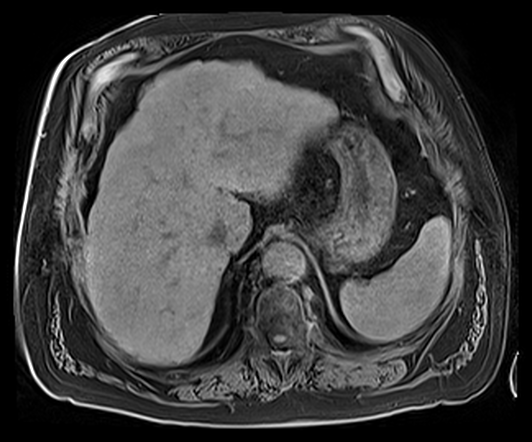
Liver MRI, transverse image.
Fat-suppressed T1 before contrast.
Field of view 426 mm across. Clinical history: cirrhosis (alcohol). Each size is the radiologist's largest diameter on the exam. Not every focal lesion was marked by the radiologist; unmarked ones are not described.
This patient had no HCC.